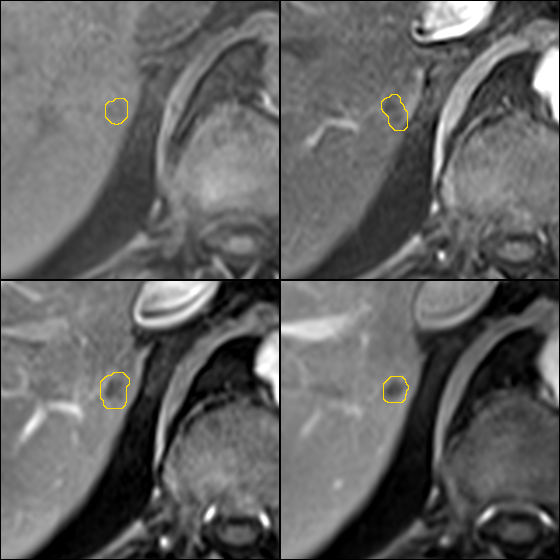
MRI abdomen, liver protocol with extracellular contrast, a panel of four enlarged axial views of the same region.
Top row, left to right: pre-contrast T1; arterial phase. Bottom row: portal venous phase; delayed phase.
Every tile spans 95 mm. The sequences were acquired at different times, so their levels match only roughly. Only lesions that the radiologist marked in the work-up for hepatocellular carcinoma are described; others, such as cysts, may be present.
Findings: A 1.2 cm observation in segment 6 is seen. It can be seen on pre-contrast T1. It has nearly the same signal as the liver in the arterial phase. It washes out in the portal venous phase and has an enhancing capsule. It is darker than the liver in the delayed phase (washout). The radiologist also recorded arterial phase hyperenhancement, which is hard to see on these views.
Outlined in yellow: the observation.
Summary: 1.2 cm observation in segment 6. Further features on the exam: fat in the lesion. LI-RADS LR-5. Diagnosed as hepatocellular carcinoma on imaging.